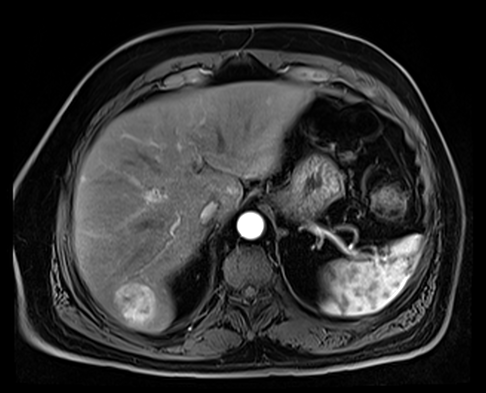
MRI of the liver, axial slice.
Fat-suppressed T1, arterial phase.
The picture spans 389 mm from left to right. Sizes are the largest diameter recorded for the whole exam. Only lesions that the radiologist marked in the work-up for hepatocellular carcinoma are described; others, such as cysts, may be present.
There is an observation of 50 mm in segments VI and VII. It is hyperenhancing in the arterial phase. 14 mm observation in segment I. It enhances more than the liver in the arterial phase.
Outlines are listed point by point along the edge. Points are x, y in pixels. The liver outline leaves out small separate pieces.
Whole exam. The observation in segments VI and VII: LR-5, HCC by imaging. The observation in segment I: LR-5, HCC by imaging.
The liver's border passes through (247, 87) (301, 90) (300, 95) (303, 98) (291, 111) (276, 138) (272, 162) (261, 171) (235, 175) (235, 180) (239, 184) (239, 198) (232, 207) (225, 209) (222, 199) (218, 196) (207, 198) (198, 207) (196, 218) (203, 230) (203, 235) (186, 256) (162, 276) (160, 283) (171, 306) (171, 317) (168, 322) (156, 331) (149, 331) (122, 321) (99, 301) (84, 275) (78, 255) (78, 199) (84, 172) (90, 159) (112, 130) (136, 111) (162, 105) (166, 102) (181, 101) (193, 96) (245, 89).